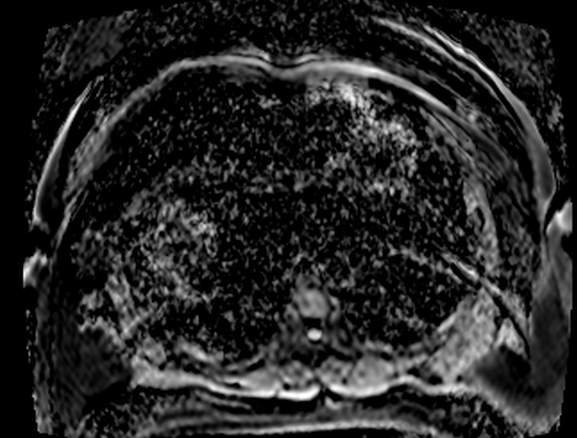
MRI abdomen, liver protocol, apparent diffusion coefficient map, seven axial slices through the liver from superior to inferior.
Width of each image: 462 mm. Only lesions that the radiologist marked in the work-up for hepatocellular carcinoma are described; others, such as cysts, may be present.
Image 1
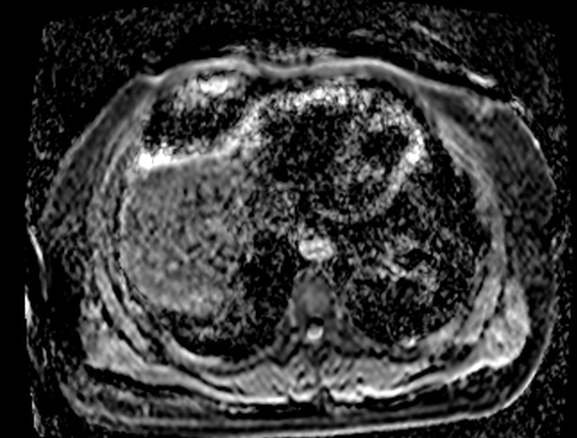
Image 2
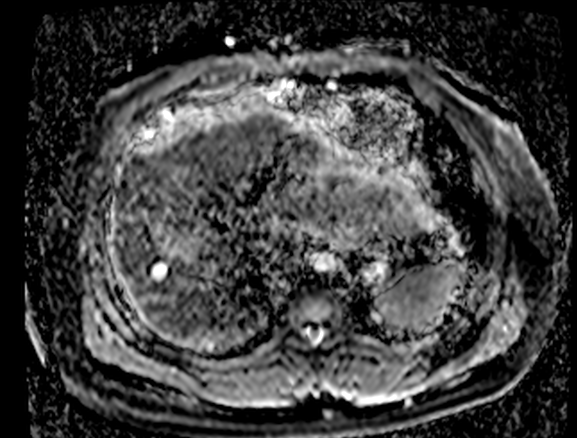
Image 3
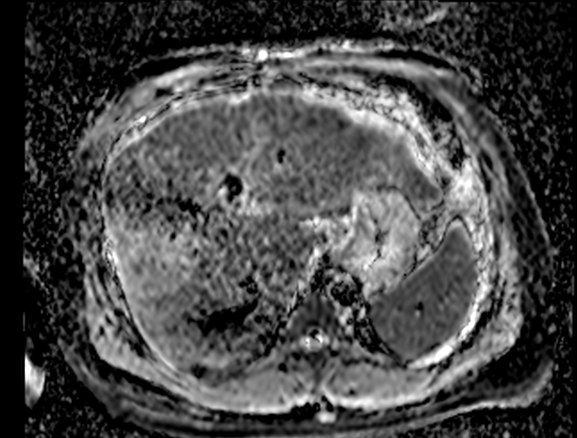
Image 4
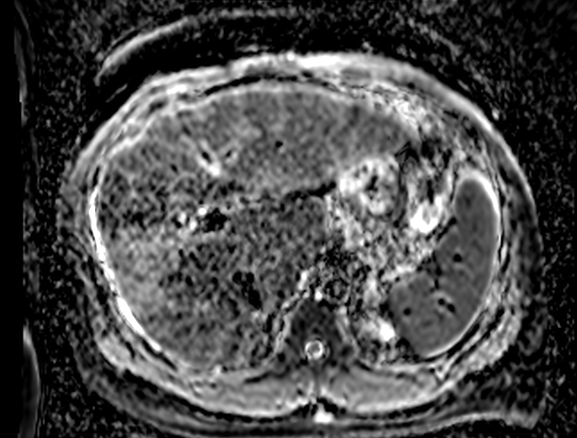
Image 5
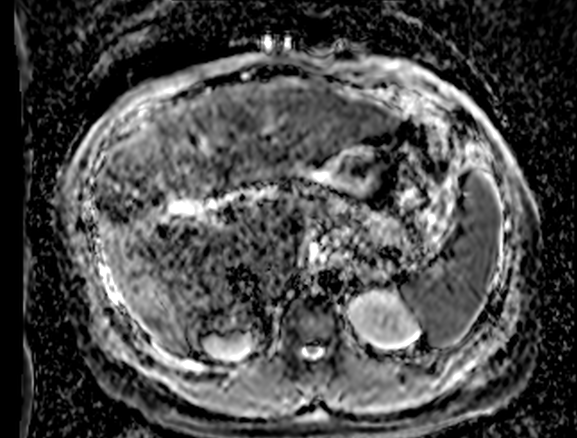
Image 6
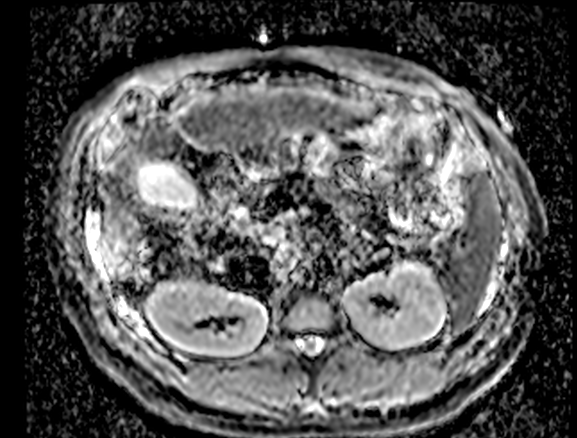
Image 7
IMPRESSION: No HCC was found on this exam. Known cirrhosis.